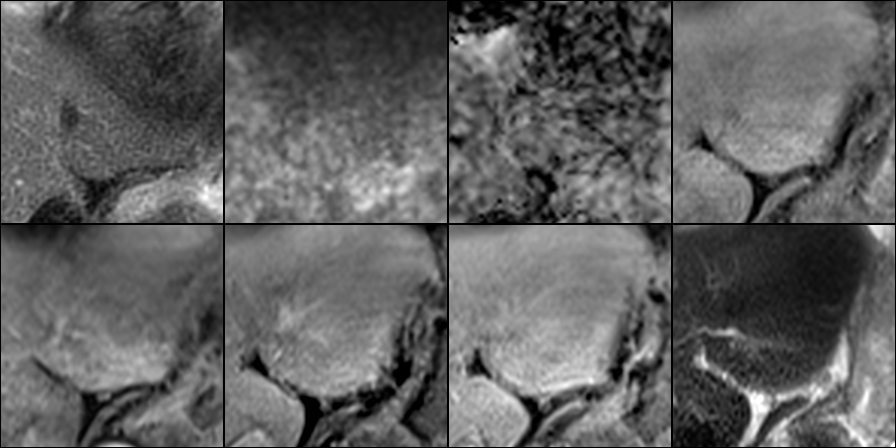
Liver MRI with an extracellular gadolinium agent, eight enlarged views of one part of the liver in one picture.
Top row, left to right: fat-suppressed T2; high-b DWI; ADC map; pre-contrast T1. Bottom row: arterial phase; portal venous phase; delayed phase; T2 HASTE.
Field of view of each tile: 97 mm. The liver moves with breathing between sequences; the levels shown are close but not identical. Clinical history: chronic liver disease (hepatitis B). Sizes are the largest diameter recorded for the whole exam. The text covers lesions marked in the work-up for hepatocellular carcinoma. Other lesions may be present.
Impression: No HCC was found on this exam.